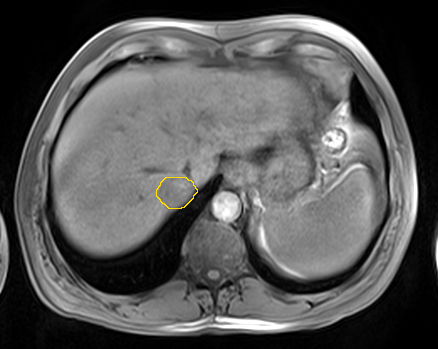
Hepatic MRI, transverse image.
Fat-suppressed T1 before contrast.
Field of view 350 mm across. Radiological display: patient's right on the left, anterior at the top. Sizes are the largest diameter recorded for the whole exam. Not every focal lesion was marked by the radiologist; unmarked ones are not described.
- Findings: A lesion of 32 mm in segment 7 is seen. It has low signal on pre-contrast T1.
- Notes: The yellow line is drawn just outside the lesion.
- Impression: Reading of the full exam: LR-5 (definitely HCC). Tissue diagnosis: moderately differentiated HCC.